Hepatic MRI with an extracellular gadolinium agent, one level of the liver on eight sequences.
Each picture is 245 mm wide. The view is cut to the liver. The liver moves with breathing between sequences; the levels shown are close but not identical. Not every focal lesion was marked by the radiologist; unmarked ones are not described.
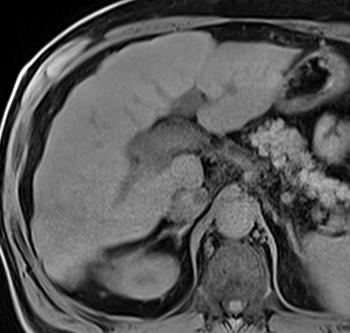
Image 1 of 8: Pre-contrast T1 with fat suppression. A 16 mm lesion in segment III has nearly the same signal as the liver on pre-contrast T1.
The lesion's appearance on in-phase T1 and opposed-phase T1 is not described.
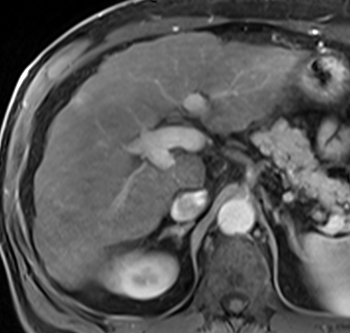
Image 2 of 8: Arterial phase T1 with fat suppression. The lesion is hyperenhancing in the arterial phase.
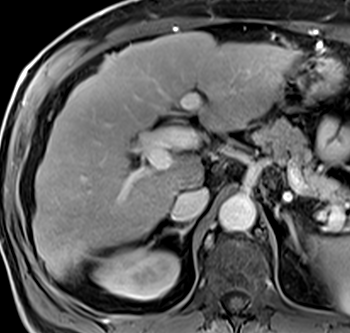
Image 3 of 8: Fat-suppressed T1, portal venous phase. The lesion does not wash out in the portal venous phase and has no enhancing capsule.
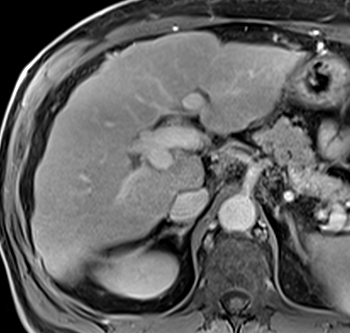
Image 4 of 8: Fat-suppressed T1, delayed phase. The lesion shows no washout in the delayed phase.
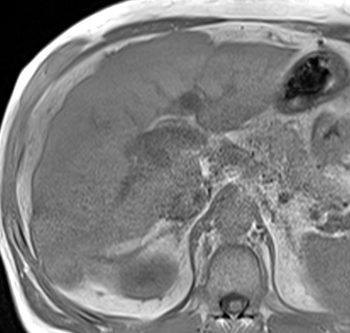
Image 5 of 8: T1 in-phase.
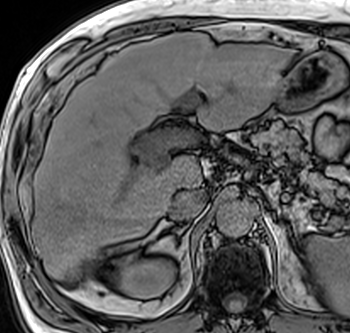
Image 6 of 8: T1 out-of-phase.
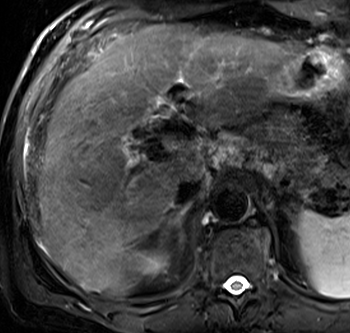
Image 7 of 8: T2 with fat suppression. The lesion is mildly hyperintense on T2.
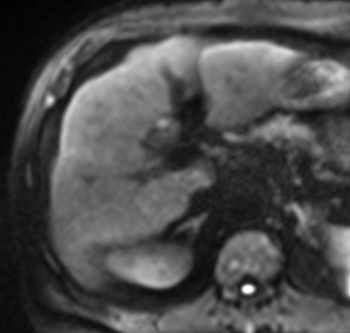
Image 8 of 8: Diffusion-weighted, high b-value, b600. The lesion is slightly brighter than the liver on high b-value diffusion.
Impression: 16 mm segment III lesion. LI-RADS LR-4. The major features alone give LR-3; ancillary features allow a step up to LR-4. Biopsy showed moderately differentiated hepatocellular carcinoma.